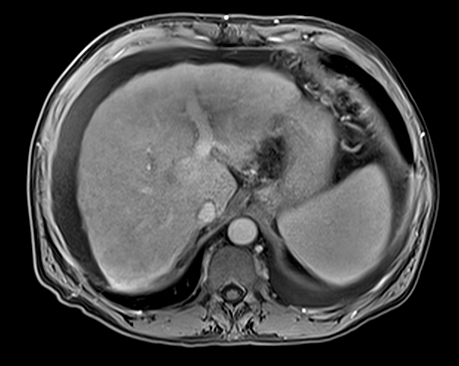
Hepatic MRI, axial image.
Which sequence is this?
T1 fat-sat after contrast, portal venous phase.
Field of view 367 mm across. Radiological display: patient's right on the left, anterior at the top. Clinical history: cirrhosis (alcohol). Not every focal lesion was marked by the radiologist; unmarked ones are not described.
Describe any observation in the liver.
This image shows a 24 mm segment 8 lesion. It is about isointense to the liver in the portal venous phase. The radiologist also recorded an enhancing capsule in the portal venous phase. Washout in the portal venous phase was recorded for this lesion and is subtle at most on this image.
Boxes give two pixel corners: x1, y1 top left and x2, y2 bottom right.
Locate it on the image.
Bounding box of the lesion: x1=176 y1=160 x2=197 y2=183. Box from a second reader's outline: x1=175 y1=160 x2=201 y2=184.
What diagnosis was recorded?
With all sequences, the radiologist's category is LR-5, definitely HCC. Biopsy: hepatocellular carcinoma.